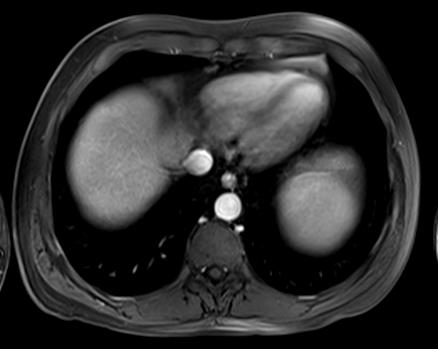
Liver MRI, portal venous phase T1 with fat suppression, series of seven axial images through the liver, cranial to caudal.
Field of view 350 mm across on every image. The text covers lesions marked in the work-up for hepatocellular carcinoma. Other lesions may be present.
(1/7)
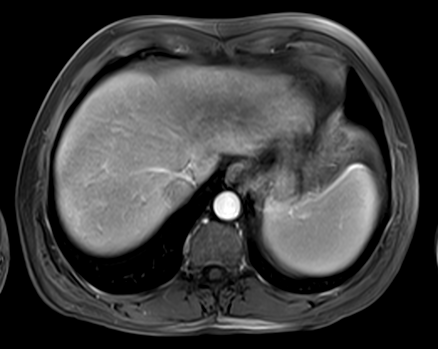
(2/7) A lesion of 32 mm in segment VII is darker than the liver in the portal venous phase (washout).
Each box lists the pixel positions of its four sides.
The lesion lies within left=163, top=175, right=195, bottom=205.
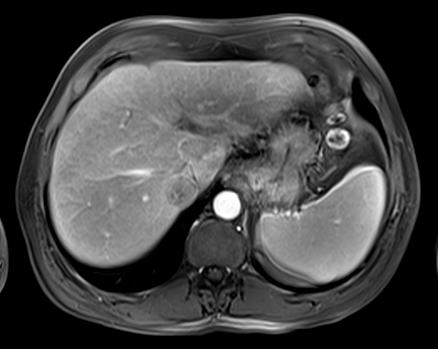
(3/7) The lesion is seen again. Position of the lesion: left=163, top=175, right=197, bottom=205.
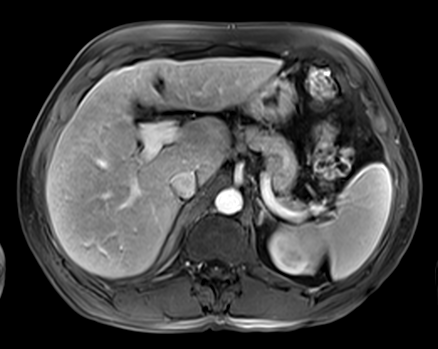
(4/7)
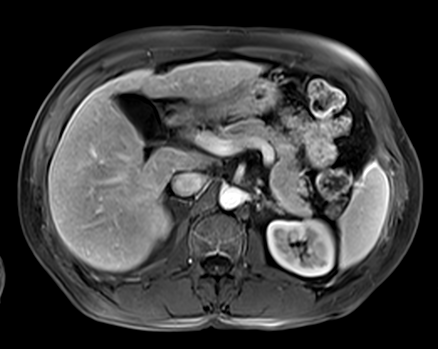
(5/7)
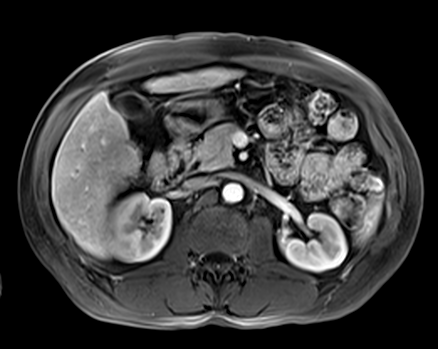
(6/7)
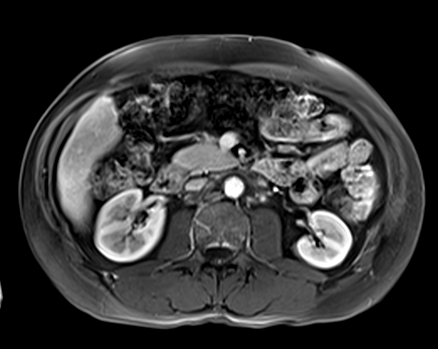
(7/7)
Marked on the whole exam (one): lesion of 32 mm in segment VII, LR-5, biopsy-proven HCC. Recorded pattern: single tumor; Barcelona criteria: early stage. The liver is cirrhotic. The radiologist recorded moderate cirrhotic distortion.